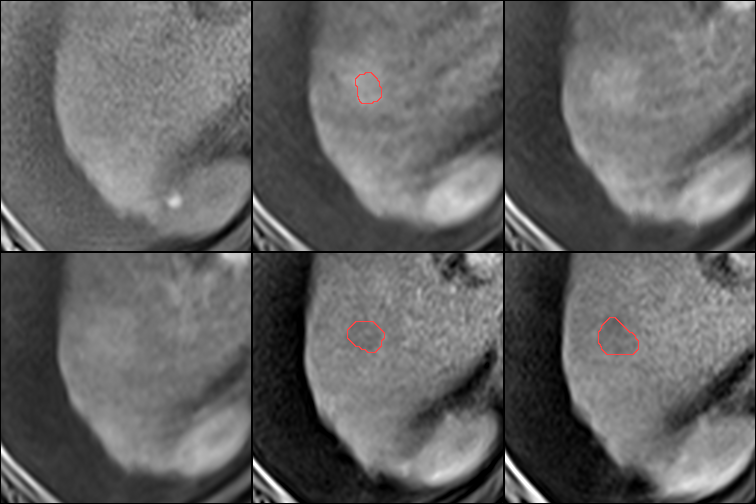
MRI of the liver with extracellular contrast, a panel of six enlarged axial views of the same region.
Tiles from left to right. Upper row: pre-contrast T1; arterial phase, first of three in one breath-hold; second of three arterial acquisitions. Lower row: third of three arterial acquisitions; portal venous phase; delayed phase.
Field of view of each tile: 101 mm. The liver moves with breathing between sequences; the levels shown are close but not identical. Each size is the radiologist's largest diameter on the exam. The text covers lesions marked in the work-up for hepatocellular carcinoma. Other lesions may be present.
Description: This image shows a lesion of 15 mm in segment VI. It is hyperenhancing in the arterial phase. It shows washout in the portal venous phase and has no enhancing capsule. It is darker than the liver in the delayed phase (washout). It is not visible on pre-contrast T1.
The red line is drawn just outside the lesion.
Summary: Lesion of 15 mm in segment VI. Major LI-RADS features recorded: arterial phase hyperenhancement and washout. LR-5 (definitely HCC). HCC by imaging criteria.